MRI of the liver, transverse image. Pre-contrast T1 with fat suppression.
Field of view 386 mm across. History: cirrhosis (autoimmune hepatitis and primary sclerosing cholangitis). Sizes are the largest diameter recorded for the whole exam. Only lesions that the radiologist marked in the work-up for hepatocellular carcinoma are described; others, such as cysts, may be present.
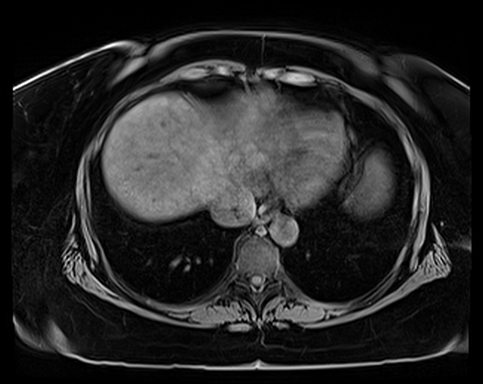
- Impression: This patient had no HCC.